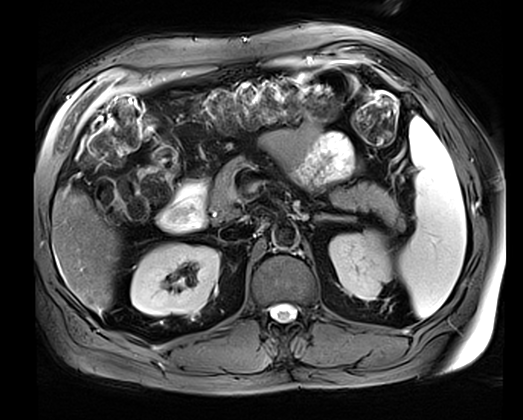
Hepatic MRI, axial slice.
T2 fat-sat.
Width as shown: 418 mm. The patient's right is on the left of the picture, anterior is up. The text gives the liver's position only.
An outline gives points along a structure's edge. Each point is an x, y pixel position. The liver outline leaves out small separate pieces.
The liver's border passes through (60, 192) (66, 192) (78, 197) (88, 198) (94, 213) (104, 226) (117, 238) (115, 270) (113, 273) (112, 284) (110, 286) (110, 299) (106, 304) (95, 305) (84, 299) (67, 278) (58, 258) (57, 245) (54, 240) (54, 203).